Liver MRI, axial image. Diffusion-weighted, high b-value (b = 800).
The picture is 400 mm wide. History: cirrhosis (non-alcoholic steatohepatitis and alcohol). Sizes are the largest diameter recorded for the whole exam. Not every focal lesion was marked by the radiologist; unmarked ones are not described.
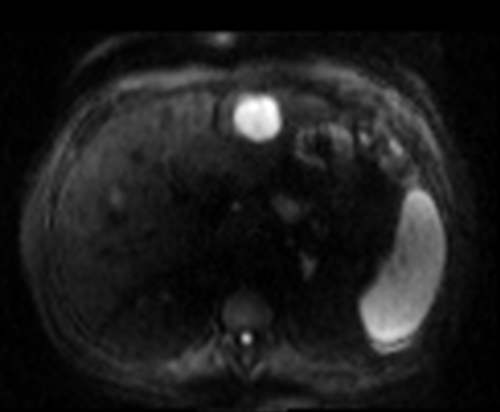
This image shows a 42 mm segment 3 observation. It is much brighter than the liver on high b-value diffusion.
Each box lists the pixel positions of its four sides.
Bounding box of the observation: left=234, top=93, right=282, bottom=141. With all sequences, the radiologist's category is LI-RADS LR-5. HCC by imaging criteria.